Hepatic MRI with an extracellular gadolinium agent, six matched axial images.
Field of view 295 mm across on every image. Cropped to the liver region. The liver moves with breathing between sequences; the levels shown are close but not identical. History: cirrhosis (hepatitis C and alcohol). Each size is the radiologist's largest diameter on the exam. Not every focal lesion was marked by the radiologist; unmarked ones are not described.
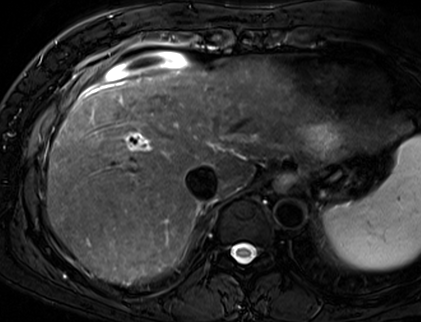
(1/6) T2 with fat suppression. A 37 mm segment 2 lesion is brighter than the liver on T2.
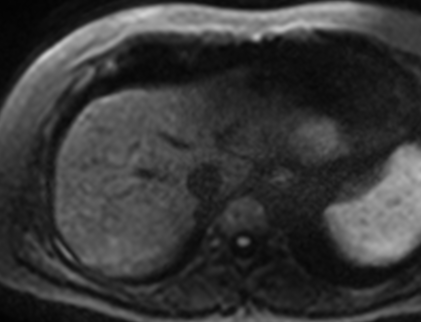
(2/6) DWI at high b-value (b = 800 s/mm²). The lesion is brighter than the liver on high b-value diffusion.
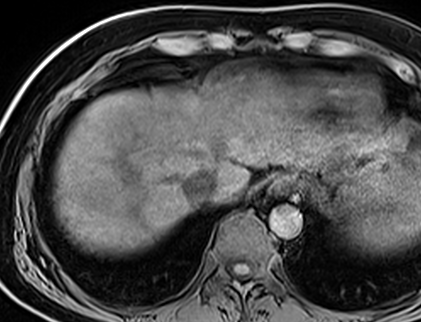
(3/6) Fat-suppressed T1 before contrast. The lesion has nearly the same signal as the liver on pre-contrast T1.
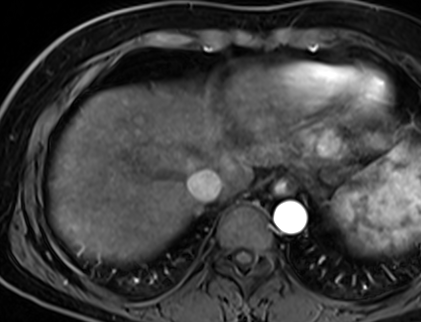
(4/6) Fat-suppressed T1, arterial phase. The lesion enhances more than the liver in the arterial phase.
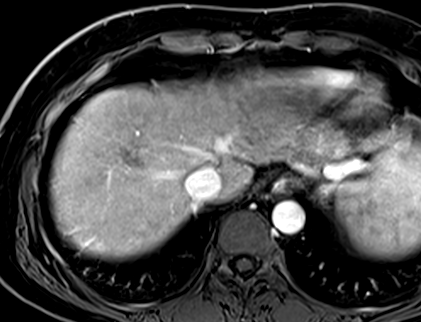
(5/6) T1 fat-sat after contrast, portal venous phase. The lesion is about isointense to the liver in the portal venous phase and shows no capsule.
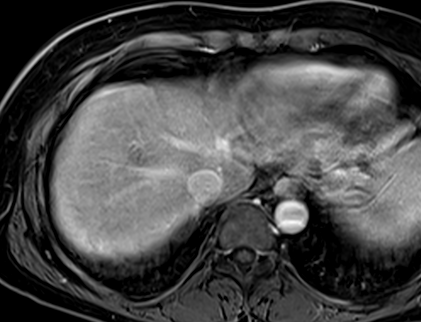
(6/6) Fat-suppressed T1, delayed phase. The lesion has nearly the same signal as the liver in the delayed phase.
Description: The radiologist also recorded washout, which is at most subtle on these images.
Conclusion: 37 mm lesion in segment 2. Major LI-RADS features recorded: arterial phase hyperenhancement and washout. LR-5, definitely HCC. HCC by imaging criteria.